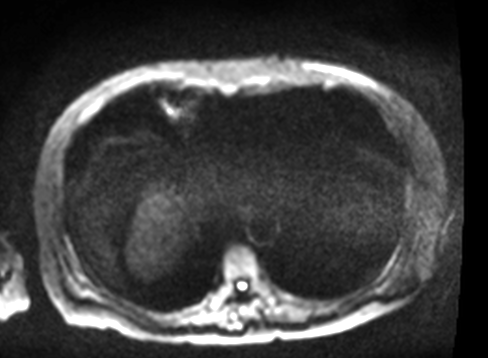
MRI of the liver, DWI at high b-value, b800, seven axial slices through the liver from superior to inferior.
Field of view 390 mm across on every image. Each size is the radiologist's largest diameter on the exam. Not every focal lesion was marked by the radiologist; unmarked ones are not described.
(1/7)
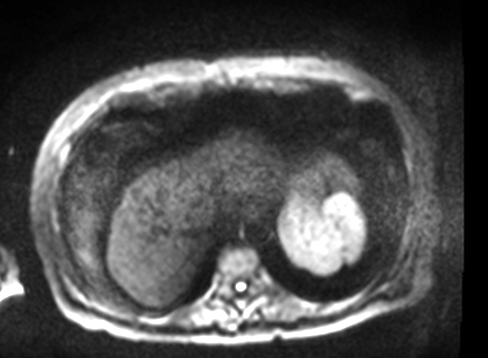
(2/7)
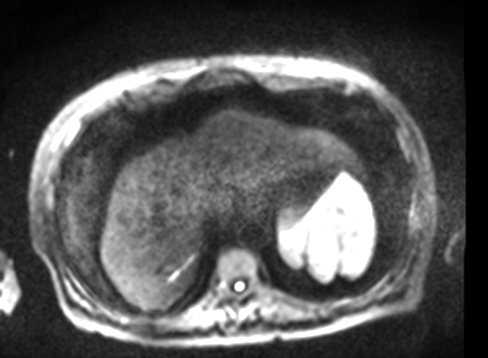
(3/7)
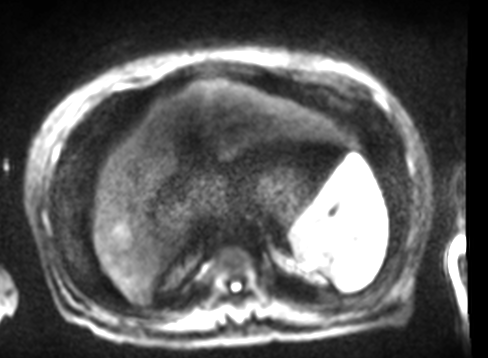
(4/7) A 15 mm segment VI lesion has high signal on high b-value diffusion.
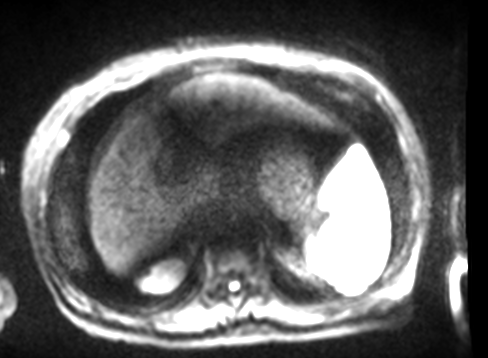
(5/7) An 18 mm lesion in segment III is hyperintense on high b-value diffusion.
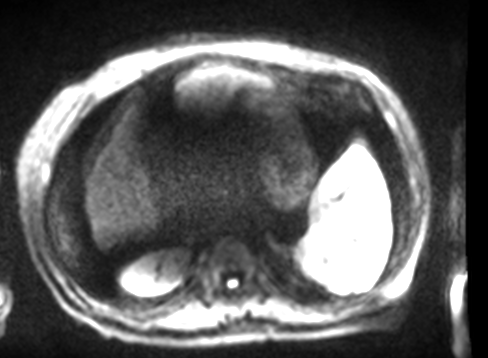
(6/7)
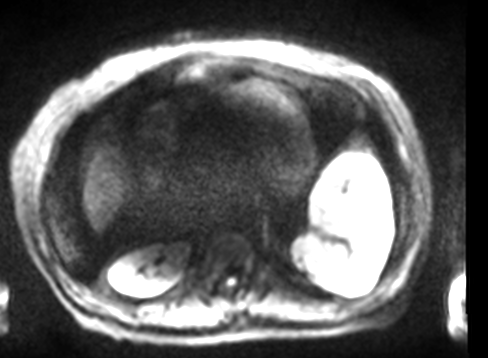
(7/7)
Marked on the whole exam (two): lesion of 18 mm in segment III, LR-5, HCC by imaging; 15 mm lesion in segment VI, LR-5, HCC by imaging. Multiple tumors, early stage by the Barcelona criteria. The liver is cirrhotic. Background liver as recorded for the exam: moderate cirrhotic distortion, a nodular contour and varices as a sign of portal hypertension.